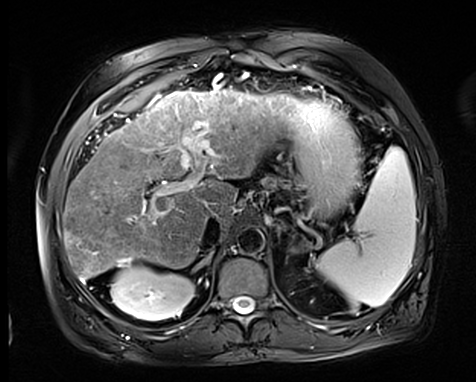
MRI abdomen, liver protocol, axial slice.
Fat-suppressed T2.
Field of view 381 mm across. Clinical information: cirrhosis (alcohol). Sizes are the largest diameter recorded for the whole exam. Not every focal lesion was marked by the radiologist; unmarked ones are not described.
There is a 2.8 cm nodule in segment 8. It is about isointense to the liver on T2. This slice passes off its center. With all sequences, the radiologist's category is LR-5 (definitely HCC). HCC by imaging criteria.